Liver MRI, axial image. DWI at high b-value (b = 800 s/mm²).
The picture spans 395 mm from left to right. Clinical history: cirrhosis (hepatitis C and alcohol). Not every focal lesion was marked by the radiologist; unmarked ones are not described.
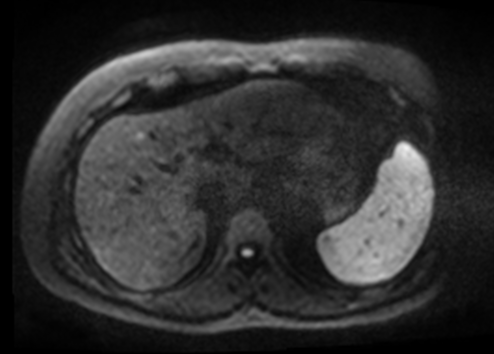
Findings: This image shows a lesion of 9 mm in segment 8. It is hyperintense on high b-value diffusion.
Conclusion: Reading of the full exam: LR-4 (probably HCC). The radiologist's working diagnosis was a dysplastic nodule.